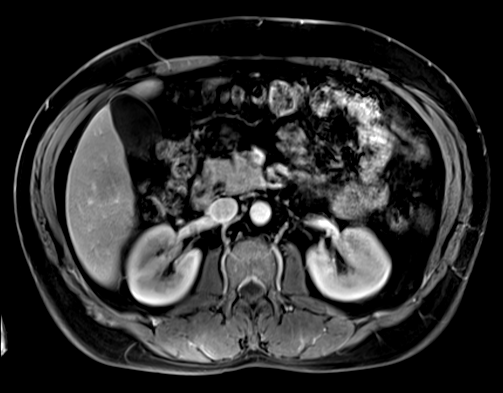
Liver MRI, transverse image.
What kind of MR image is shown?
Portal venous phase T1 with fat suppression.
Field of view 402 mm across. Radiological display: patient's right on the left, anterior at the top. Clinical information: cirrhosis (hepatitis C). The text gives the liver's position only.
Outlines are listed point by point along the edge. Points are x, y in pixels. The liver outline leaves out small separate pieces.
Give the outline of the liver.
The outline of the liver runs through 106,107 108,109 112,130 117,136 122,148 122,158 127,174 127,183 132,196 133,213 131,215 131,220 133,222 132,226 120,246 117,274 112,285 99,280 89,270 80,257 72,241 68,218 68,188 72,166 84,137 94,121.